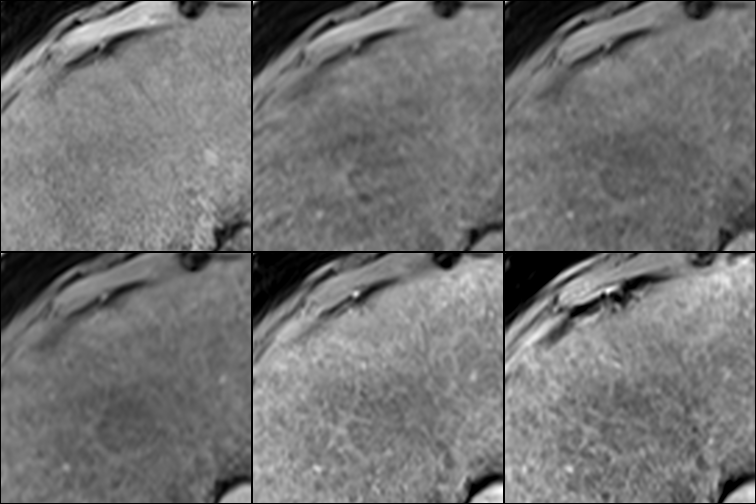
MRI abdomen, liver protocol with an extracellular gadolinium agent, six enlarged views of one part of the liver in one picture.
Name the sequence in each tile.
Tiles from left to right. Upper row: pre-contrast T1; first of three arterial acquisitions; second of three arterial acquisitions. Lower row: arterial phase, third of three in one breath-hold; portal venous phase; delayed phase.
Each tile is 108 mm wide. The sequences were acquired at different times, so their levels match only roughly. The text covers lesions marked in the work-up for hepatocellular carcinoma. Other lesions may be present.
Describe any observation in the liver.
No hepatocellular carcinoma was diagnosed in this patient. Known cirrhosis.